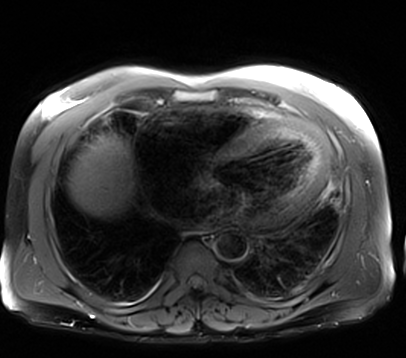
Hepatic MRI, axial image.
T2 with fat suppression.
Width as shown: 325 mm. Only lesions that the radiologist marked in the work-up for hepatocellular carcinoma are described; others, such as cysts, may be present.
No hepatocellular carcinoma was diagnosed in this patient. Background: cirrhosis.